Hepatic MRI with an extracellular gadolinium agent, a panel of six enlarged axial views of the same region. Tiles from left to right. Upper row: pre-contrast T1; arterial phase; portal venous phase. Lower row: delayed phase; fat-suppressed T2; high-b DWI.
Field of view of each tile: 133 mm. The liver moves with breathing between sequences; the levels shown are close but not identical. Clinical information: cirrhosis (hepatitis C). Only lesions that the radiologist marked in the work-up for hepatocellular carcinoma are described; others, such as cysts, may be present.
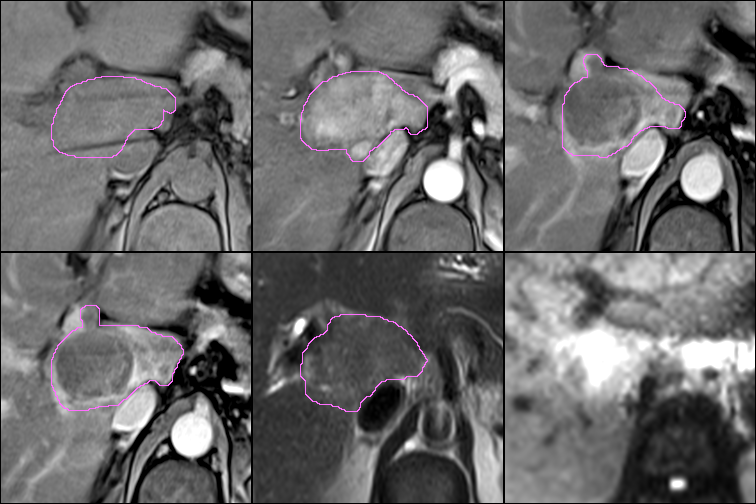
Findings: A lesion of 70 mm in segment I is seen. It has nearly the same signal as the liver on pre-contrast T1. It is hyperenhancing in the arterial phase. It is darker than the liver in the portal venous phase (washout) and has an enhancing capsule. It is darker than the liver in the delayed phase (washout). It is slightly brighter than the liver on T2.
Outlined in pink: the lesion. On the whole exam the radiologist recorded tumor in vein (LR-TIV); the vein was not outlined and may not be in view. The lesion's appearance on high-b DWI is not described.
Impression: 70 mm segment I lesion. Also recorded: mosaic architecture. Recorded diagnosis: HCC.